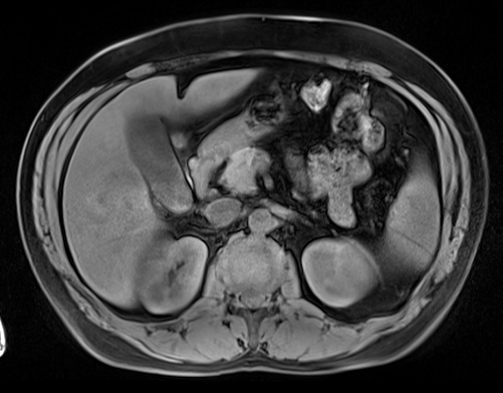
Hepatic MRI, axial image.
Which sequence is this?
Unenhanced T1 fat-sat.
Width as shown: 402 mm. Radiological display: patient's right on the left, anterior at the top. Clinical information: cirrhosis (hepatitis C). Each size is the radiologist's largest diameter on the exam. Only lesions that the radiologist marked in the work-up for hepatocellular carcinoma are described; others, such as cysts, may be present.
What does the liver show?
This image shows an observation of 24 mm in segment 5. It is about isointense to the liver on pre-contrast T1. It is cut away from its widest part here.
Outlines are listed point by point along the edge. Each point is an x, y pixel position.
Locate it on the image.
The outline of the observation runs through 91,193 103,193 107,197 105,204 99,211 95,210 89,202 89,194.
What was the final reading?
On the whole exam it was read as LI-RADS LR-3. Recorded as a presumed dysplastic nodule; not diagnosed as HCC.